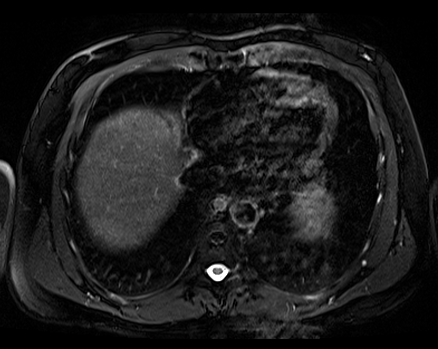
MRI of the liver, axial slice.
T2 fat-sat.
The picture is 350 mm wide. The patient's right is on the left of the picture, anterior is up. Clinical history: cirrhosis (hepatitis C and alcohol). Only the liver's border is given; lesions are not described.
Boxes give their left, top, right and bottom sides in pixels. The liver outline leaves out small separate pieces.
The liver lies within left=80, top=112, right=187, bottom=243.